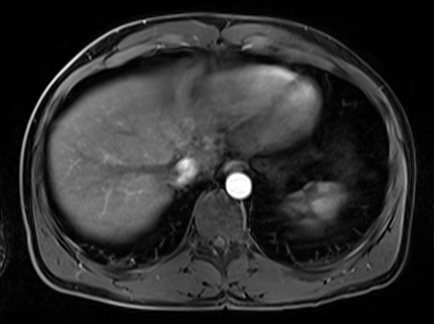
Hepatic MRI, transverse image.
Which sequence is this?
T1 fat-sat after contrast, arterial phase.
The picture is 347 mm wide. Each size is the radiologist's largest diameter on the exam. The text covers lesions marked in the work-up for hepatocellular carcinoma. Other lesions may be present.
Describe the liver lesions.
No hepatocellular carcinoma was diagnosed in this patient. Chronic liver disease without cirrhosis.
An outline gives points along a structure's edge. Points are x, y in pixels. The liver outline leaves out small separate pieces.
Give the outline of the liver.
The outline of the liver runs through (201, 59) (204, 59) (208, 70) (205, 74) (205, 99) (217, 122) (216, 134) (212, 143) (212, 148) (217, 160) (206, 170) (203, 170) (200, 163) (189, 155) (180, 156) (173, 160) (172, 169) (176, 171) (177, 174) (173, 179) (165, 184) (166, 188) (171, 193) (171, 199) (148, 229) (122, 240) (110, 239) (88, 232) (76, 223) (67, 212) (55, 188) (50, 165) (50, 141) (59, 120) (81, 99) (101, 86) (114, 80) (154, 73) (168, 67) (199, 61).